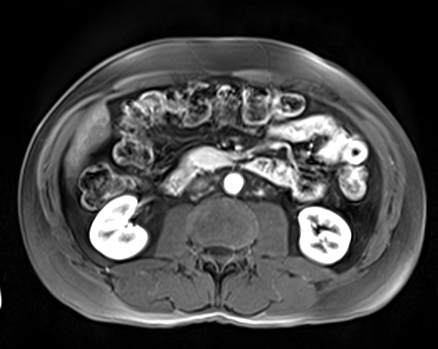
MRI abdomen, liver protocol, axial slice.
T1 fat-sat after contrast, arterial phase.
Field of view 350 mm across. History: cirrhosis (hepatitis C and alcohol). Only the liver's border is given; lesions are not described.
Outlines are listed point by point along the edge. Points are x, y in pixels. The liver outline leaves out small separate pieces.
The outline of the liver runs through (103, 107) (105, 108) (106, 117) (109, 122) (108, 133) (95, 148) (88, 151) (86, 163) (79, 167) (76, 172) (70, 173) (65, 166) (65, 158) (74, 144) (75, 133) (87, 119).